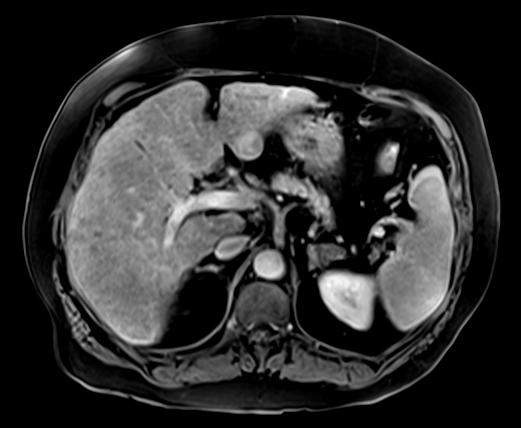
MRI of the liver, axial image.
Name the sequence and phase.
Delayed phase T1 with fat suppression.
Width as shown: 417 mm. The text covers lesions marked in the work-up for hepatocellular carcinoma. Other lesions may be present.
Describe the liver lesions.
There is a 17 mm segment VI observation. It has nearly the same signal as the liver in the delayed phase and is bordered by an enhancing capsule. Washout in the delayed phase was recorded for this lesion and is subtle at most on this image. An observation of 25 mm in segment III is seen. It is about isointense to the liver in the delayed phase and has an enhancing capsule. The radiologist also recorded washout in the delayed phase, which is at most subtle on this image.
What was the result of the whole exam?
Whole exam. The observation in segment VI: LR-5, HCC by imaging. The observation in segment III: LR-5, HCC by imaging.